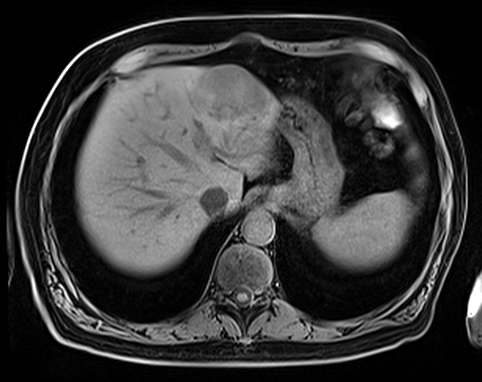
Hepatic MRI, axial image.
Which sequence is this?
Pre-contrast T1 with fat suppression.
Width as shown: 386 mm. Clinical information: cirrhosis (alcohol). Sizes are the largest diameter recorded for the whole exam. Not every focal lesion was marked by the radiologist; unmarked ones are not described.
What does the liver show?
There is a 62 mm lesion in segments 2 and 3. It is hypointense on pre-contrast T1.
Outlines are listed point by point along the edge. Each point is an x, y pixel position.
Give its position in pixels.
Outline of the lesion: 219,64 241,66 245,71 254,72 262,82 265,93 254,108 254,112 244,112 229,120 221,112 199,104 200,76.
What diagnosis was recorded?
On the whole exam it was read as LI-RADS LR-5. Diagnosed as hepatocellular carcinoma on imaging.